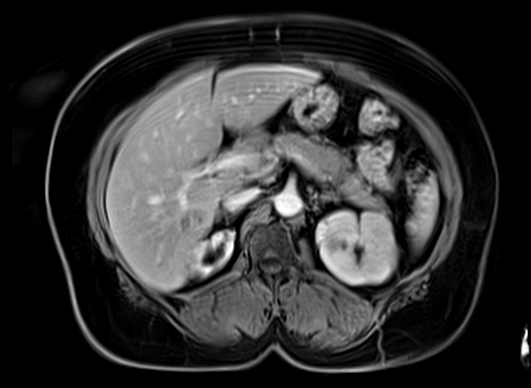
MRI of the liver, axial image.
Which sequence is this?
T1 fat-sat after contrast, delayed phase.
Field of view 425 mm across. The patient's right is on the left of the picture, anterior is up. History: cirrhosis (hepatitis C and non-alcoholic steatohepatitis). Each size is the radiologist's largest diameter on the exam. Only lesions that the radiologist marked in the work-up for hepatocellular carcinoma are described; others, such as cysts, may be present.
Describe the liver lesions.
An observation of 30 mm in segment VII is seen. It washes out in the delayed phase.
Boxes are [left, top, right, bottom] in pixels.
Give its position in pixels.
Bounding box of the observation: [182, 210, 206, 232].